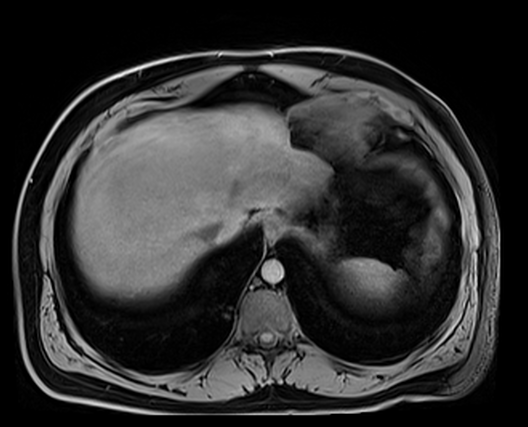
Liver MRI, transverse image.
Unenhanced T1 fat-sat.
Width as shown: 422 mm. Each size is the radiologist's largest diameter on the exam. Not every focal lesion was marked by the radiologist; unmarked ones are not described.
No HCC was found on this exam. The liver is cirrhotic.